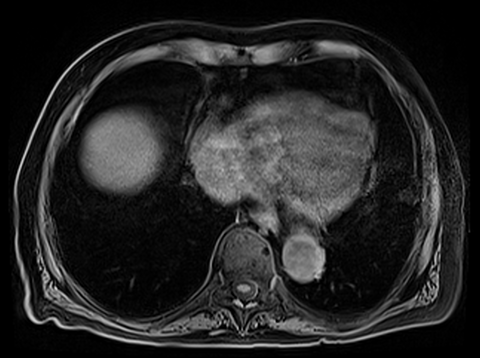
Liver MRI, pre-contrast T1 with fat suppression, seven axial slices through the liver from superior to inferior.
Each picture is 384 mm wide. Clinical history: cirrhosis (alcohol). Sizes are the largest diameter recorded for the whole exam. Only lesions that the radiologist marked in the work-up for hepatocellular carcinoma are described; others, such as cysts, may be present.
Image 1 of 7
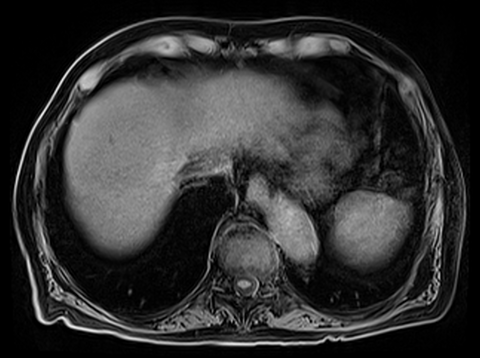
Image 2 of 7
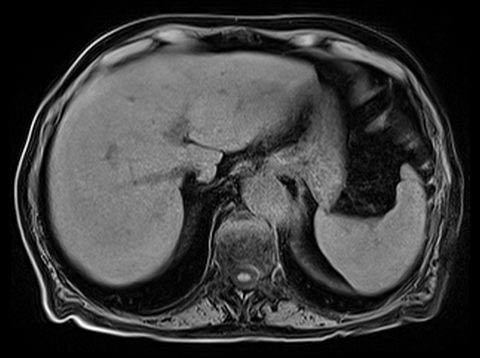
Image 3 of 7
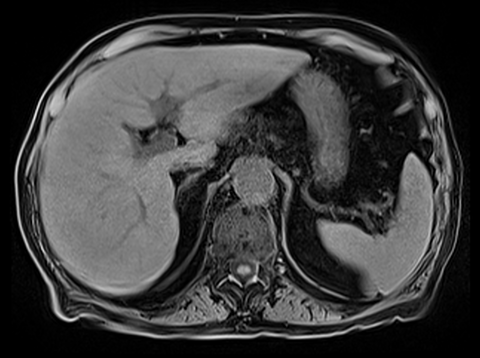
Image 4 of 7
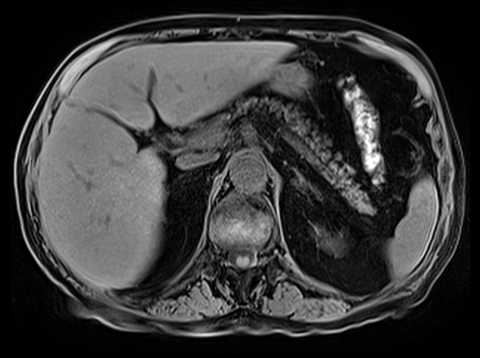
Image 5 of 7
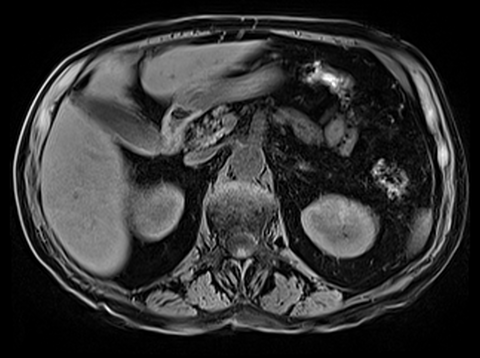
Image 6 of 7
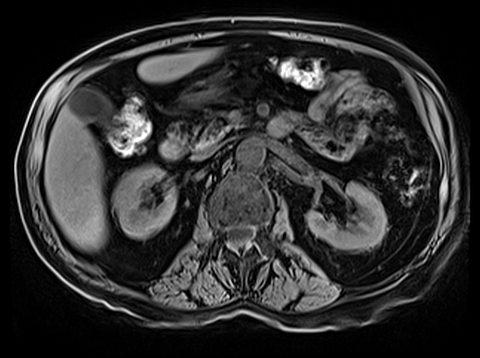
Image 7 of 7
{"impression": "No HCC was found on this exam."}